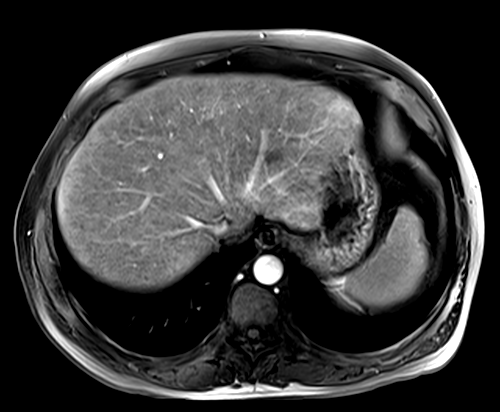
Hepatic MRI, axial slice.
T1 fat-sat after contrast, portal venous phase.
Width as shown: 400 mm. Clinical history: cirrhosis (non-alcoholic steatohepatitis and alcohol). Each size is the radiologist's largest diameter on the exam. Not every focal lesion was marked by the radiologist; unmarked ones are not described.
- Findings: This image shows an observation of 28 mm in segment 2. It is about isointense to the liver in the portal venous phase and is bordered by an enhancing capsule. Washout in the portal venous phase was recorded for this lesion and is subtle at most on this image.
- Impression: On the whole exam it was read as LI-RADS category LR-5 (definitely HCC). Diagnosed as hepatocellular carcinoma on imaging.